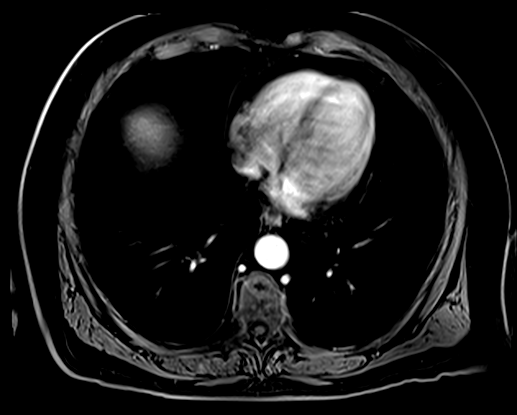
Liver MRI, axial slice.
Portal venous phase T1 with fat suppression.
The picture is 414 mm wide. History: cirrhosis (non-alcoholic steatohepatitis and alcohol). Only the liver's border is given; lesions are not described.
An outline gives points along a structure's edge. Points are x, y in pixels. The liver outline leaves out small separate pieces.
The liver's border passes through 145,105 155,105 166,110 175,124 180,136 180,142 175,157 169,165 160,170 147,170 136,163 123,143 123,125 125,120 137,108.